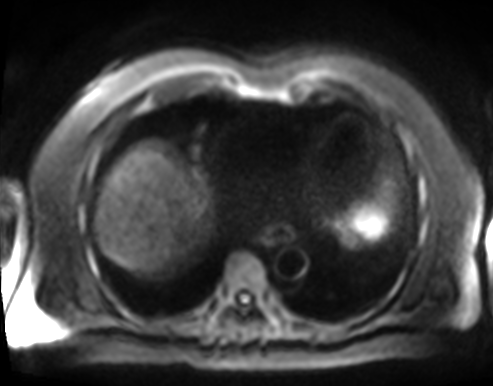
Hepatic MRI, diffusion-weighted, high b-value, b600, series of seven axial images through the liver, cranial to caudal.
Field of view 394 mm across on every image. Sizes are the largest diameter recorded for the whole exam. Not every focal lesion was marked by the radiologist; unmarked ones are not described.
Image 1 of 7
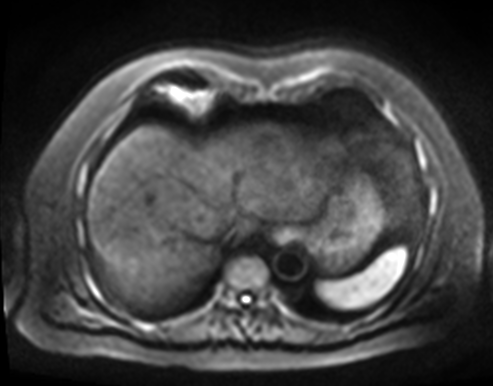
Image 2 of 7
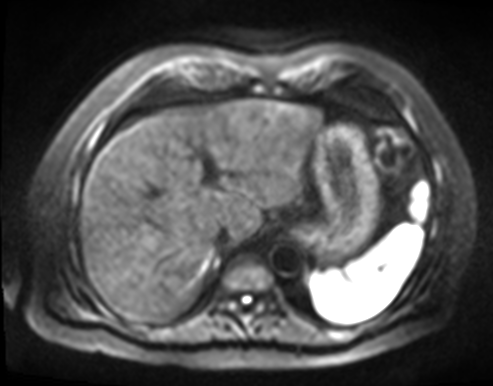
Image 3 of 7
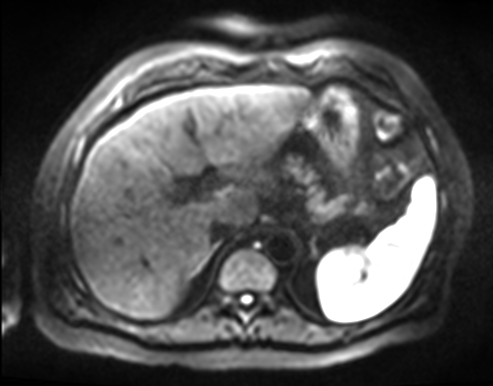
Image 4 of 7
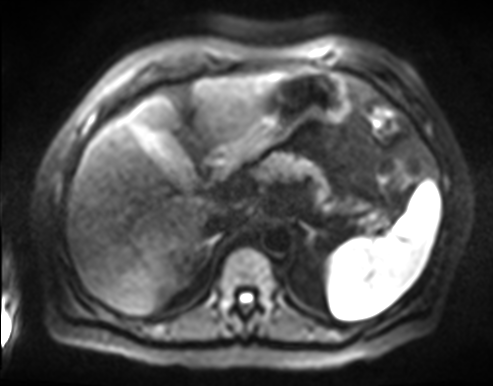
Image 5 of 7
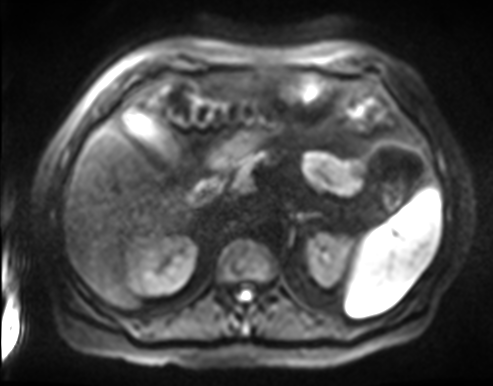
Image 6 of 7
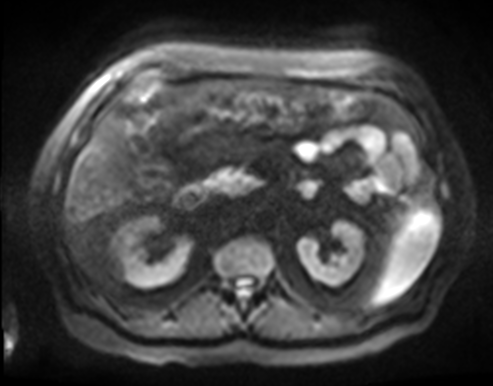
Image 7 of 7
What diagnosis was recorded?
No HCC was found on this exam. The liver is cirrhotic.